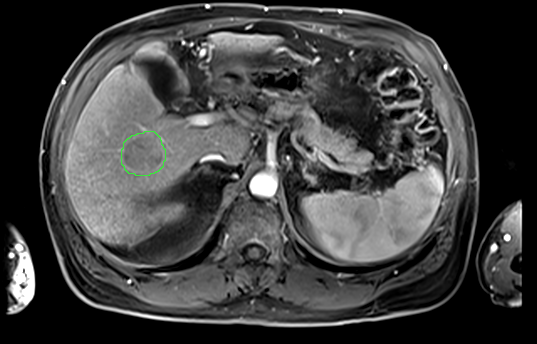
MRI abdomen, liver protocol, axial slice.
T1 fat-sat after contrast, portal venous phase.
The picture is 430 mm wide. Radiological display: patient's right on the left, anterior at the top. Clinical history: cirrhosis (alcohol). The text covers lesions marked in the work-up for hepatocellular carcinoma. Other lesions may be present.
Description: A 3.4 cm observation in segment 5 is seen. It shows washout in the portal venous phase. An enhancing capsule in the portal venous phase was recorded for this lesion.
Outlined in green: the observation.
Impression: With all sequences, the radiologist's category is LI-RADS LR-5. Biopsy: well differentiated hepatocellular carcinoma.